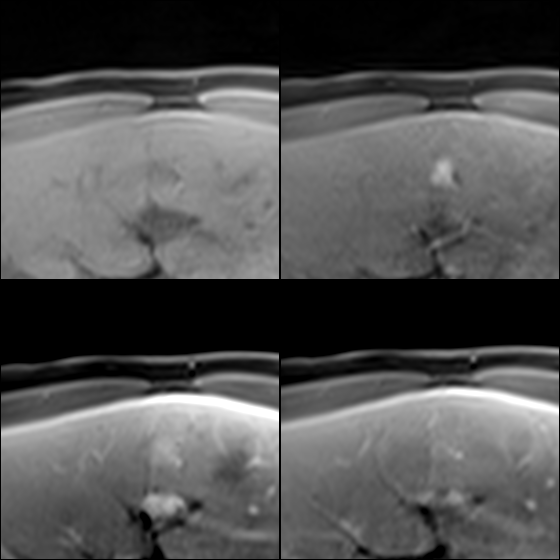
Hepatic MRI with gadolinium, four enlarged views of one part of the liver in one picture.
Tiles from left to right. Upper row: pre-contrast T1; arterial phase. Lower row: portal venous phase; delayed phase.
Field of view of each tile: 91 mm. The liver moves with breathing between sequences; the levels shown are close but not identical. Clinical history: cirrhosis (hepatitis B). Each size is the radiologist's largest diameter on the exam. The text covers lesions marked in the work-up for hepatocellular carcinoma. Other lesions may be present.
There is a nodule of 12 mm in segment 2. It is hypointense on pre-contrast T1. It enhances more than the liver in the arterial phase. It is brighter than the liver in the portal venous phase and shows no capsule. It has nearly the same signal as the liver in the delayed phase. The radiologist also recorded washout, which is at most subtle on these views.
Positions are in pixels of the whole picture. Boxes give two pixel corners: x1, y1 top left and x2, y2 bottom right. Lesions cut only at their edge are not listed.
On the delayed phase tile, the nodule lies within x1=435 y1=444 x2=452 y2=461. LI-RADS LR-5. Diagnosed as hepatocellular carcinoma on imaging.